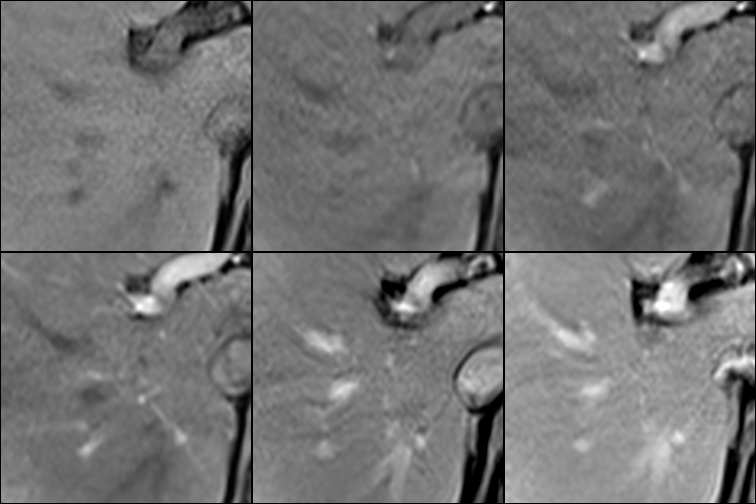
Hepatic MRI with gadolinium, a panel of six enlarged axial views of the same region.
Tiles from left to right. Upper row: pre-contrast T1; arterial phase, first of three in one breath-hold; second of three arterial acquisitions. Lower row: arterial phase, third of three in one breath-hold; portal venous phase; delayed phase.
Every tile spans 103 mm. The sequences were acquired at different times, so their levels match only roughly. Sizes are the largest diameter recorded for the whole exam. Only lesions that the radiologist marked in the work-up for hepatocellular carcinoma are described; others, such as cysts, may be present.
IMPRESSION: No HCC was found on this exam. No cirrhosis was recorded.